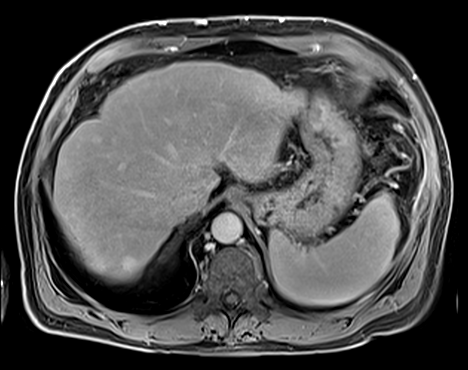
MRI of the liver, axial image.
T1 fat-sat after contrast, delayed phase.
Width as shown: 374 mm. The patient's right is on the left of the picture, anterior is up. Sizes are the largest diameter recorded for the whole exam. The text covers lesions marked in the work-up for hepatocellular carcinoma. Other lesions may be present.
- Findings: This image shows a lesion of 12 mm in segment 8. It shows no washout in the delayed phase and shows no capsule. 15 mm lesion in segment 7. It remains hyperintense to the liver in the delayed phase without washout and shows no capsule.
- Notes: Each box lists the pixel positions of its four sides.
- Position: The lesion in segment 8 lies within left=93, top=135, right=101, bottom=142. Position of the lesion in segment 7: left=123, top=255, right=135, bottom=270.